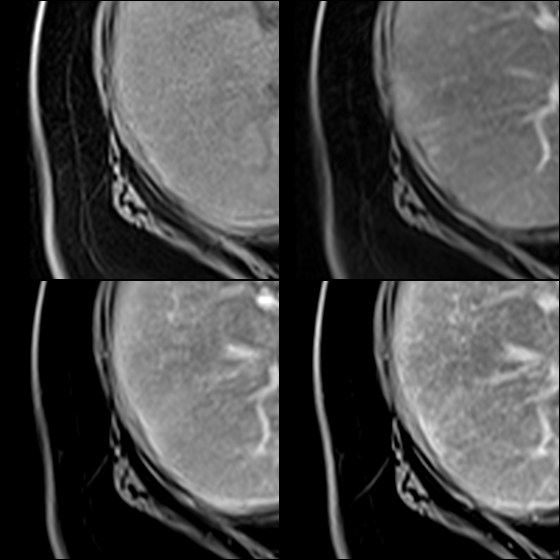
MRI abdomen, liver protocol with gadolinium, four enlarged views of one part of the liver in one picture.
Top row, left to right: pre-contrast T1; arterial phase. Bottom row: portal venous phase; delayed phase.
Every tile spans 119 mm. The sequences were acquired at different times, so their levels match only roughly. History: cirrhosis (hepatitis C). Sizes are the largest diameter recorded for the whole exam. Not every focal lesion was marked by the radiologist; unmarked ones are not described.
{"impression": "No HCC was found on this exam."}